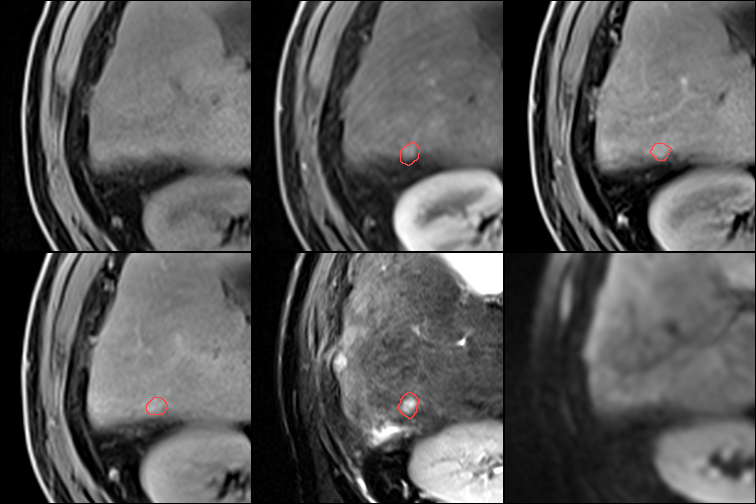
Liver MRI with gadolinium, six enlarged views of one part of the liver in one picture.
Top row, left to right: pre-contrast T1; arterial phase; portal venous phase. Bottom row: delayed phase; fat-suppressed T2; high-b DWI.
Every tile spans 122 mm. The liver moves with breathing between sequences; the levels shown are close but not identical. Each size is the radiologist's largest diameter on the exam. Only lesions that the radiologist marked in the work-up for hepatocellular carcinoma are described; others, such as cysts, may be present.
A lesion of 10 mm in segment 6 is seen. It is brighter than the liver in the arterial phase. It remains hyperintense to the liver in the portal venous phase without washout and shows no capsule. It remains hyperintense to the liver in the delayed phase without washout. It is hyperintense on T2. It is not visible on pre-contrast T1 or on high b-value diffusion.
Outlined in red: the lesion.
LR-2, probably benign. Final label: hemangioma.